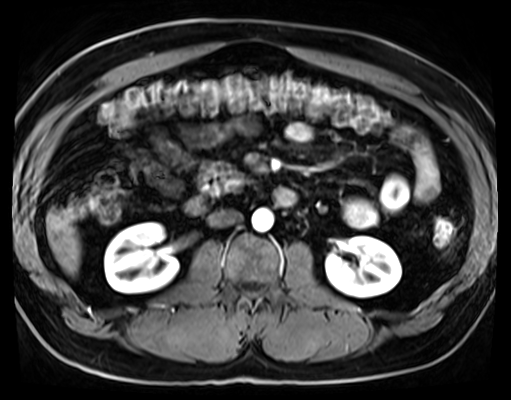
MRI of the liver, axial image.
T1 fat-sat after contrast, arterial phase.
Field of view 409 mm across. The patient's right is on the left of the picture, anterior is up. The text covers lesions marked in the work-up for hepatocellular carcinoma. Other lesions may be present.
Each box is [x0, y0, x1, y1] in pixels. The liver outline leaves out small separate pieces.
Bounding box of the liver: [48, 211, 80, 275].